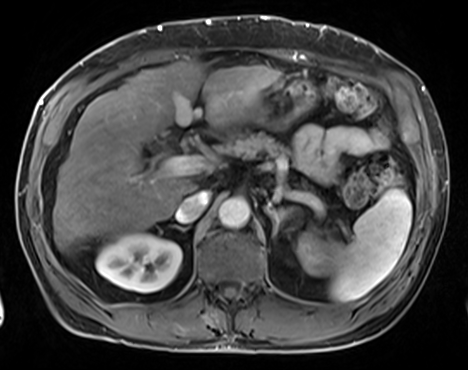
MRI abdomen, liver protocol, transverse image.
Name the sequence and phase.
Arterial phase T1 with fat suppression.
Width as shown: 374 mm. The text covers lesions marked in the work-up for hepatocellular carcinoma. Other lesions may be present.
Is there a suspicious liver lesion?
This image shows a 1.6 cm segment 3 nodule. It is brighter than the liver in the arterial phase.
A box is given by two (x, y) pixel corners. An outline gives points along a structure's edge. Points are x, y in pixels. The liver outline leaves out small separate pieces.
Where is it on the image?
Position of the nodule: (207, 101)-(222, 115).
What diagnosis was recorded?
On the whole exam it was read as LI-RADS LR-4. Biopsy showed moderately differentiated hepatocellular carcinoma.
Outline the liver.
The outline of the liver runs through (172, 63) (190, 63) (209, 71) (264, 67) (274, 74) (279, 74) (260, 91) (259, 112) (252, 121) (246, 124) (230, 122) (216, 127) (210, 122) (207, 118) (205, 98) (202, 94) (206, 85) (209, 84) (205, 76) (201, 78) (196, 86) (193, 101) (183, 89) (175, 88) (171, 92) (173, 107) (171, 121) (162, 125) (154, 135) (143, 143) (140, 152) (140, 166) (135, 172) (129, 174) (128, 178) (135, 184) (163, 180) (187, 180) (193, 186) (185, 191) (165, 216) (139, 231) (91, 238) (86, 240) (74, 254) (67, 254) (58, 243) (55, 222) (56, 197) (60, 175) (70, 160) (76, 136) (84, 117) (97, 100) (124, 89) (145, 69) (156, 69).